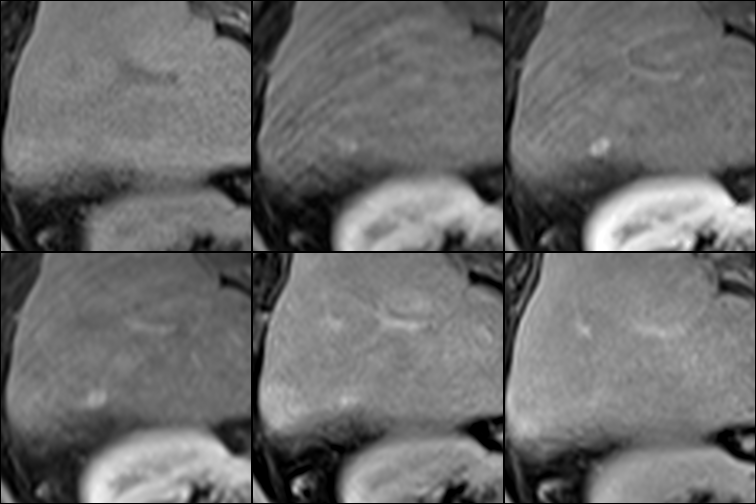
MRI abdomen, liver protocol with gadolinium, six enlarged views of one part of the liver in one picture.
Top row, left to right: pre-contrast T1; first of three arterial acquisitions; second of three arterial acquisitions. Bottom row: arterial phase, third of three in one breath-hold; portal venous phase; delayed phase.
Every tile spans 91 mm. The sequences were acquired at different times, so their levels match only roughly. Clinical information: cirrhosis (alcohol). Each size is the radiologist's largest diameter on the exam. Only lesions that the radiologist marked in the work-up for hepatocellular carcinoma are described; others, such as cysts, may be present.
A lesion of 10 mm in segment 6 is seen. It is brighter than the liver in the arterial phase. It remains hyperintense to the liver in the portal venous phase without washout and shows no capsule. It shows no washout in the delayed phase. It is not visible on pre-contrast T1. LR-2 (probably benign). Final label: hemangioma.